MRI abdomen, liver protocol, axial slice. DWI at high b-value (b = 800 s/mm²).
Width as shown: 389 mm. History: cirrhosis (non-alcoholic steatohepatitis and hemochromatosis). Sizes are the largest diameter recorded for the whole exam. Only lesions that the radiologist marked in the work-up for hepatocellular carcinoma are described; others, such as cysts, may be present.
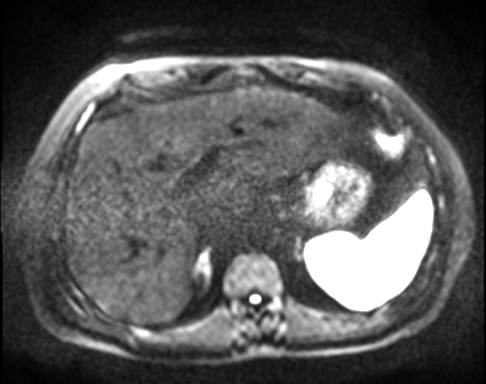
{"impression": "No HCC was found on this exam."}